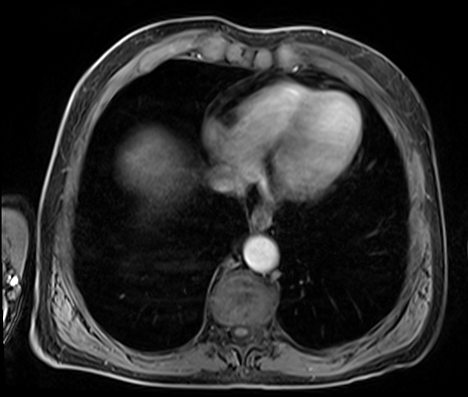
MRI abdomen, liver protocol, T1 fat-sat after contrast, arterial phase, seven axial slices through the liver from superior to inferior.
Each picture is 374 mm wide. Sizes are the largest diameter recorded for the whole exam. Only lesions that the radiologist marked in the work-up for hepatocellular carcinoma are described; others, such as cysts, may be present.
1.
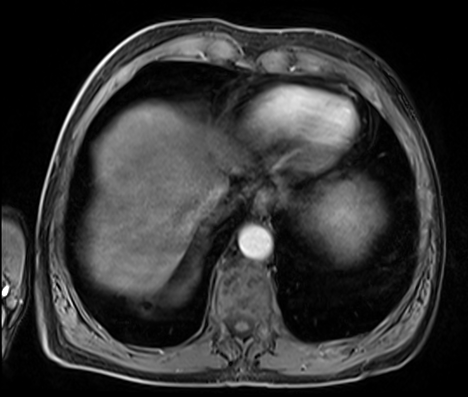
2.
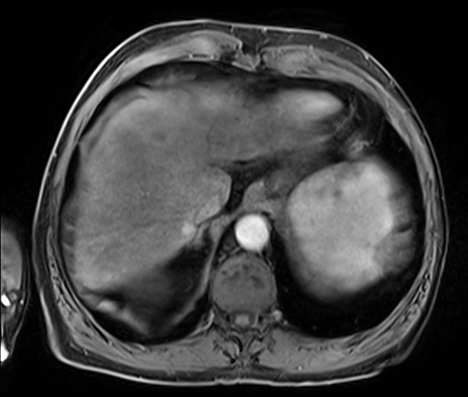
3.
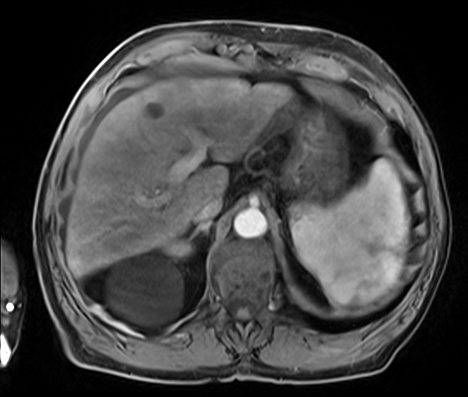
4.
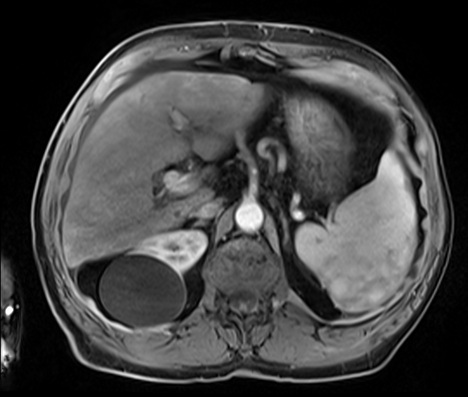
5.
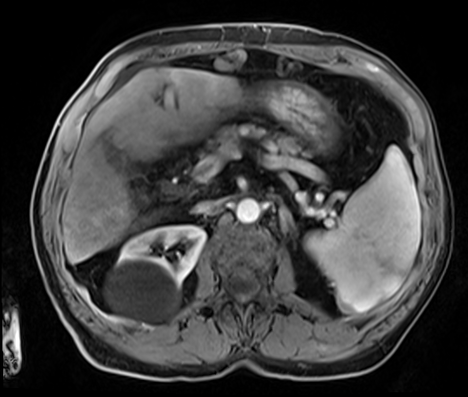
6.
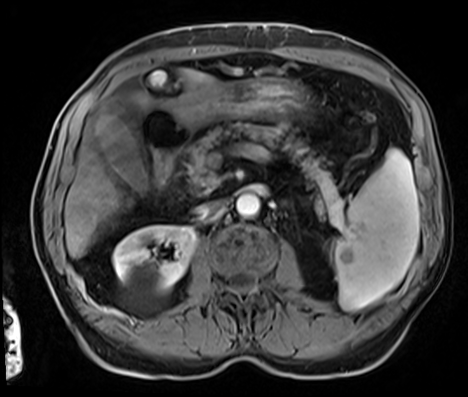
7.
Conclusion: No HCC was found on this exam. The liver is cirrhotic.